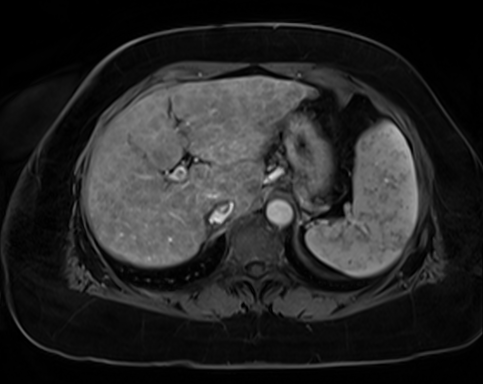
MRI abdomen, liver protocol, axial slice.
Early post-contrast T1 with fat suppression.
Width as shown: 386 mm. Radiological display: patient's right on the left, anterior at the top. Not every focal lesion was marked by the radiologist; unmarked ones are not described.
This patient had no HCC. The liver is cirrhotic.